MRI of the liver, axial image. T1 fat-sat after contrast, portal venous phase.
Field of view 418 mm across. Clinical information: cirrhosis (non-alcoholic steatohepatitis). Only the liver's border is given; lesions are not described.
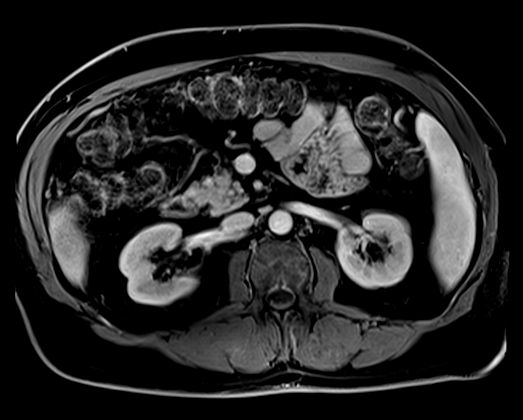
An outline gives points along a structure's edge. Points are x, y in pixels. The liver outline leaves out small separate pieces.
Liver outline: 57,218 65,218 70,231 84,245 84,263 81,266 81,273 78,279 74,279 69,273 63,265 56,250 55,220.